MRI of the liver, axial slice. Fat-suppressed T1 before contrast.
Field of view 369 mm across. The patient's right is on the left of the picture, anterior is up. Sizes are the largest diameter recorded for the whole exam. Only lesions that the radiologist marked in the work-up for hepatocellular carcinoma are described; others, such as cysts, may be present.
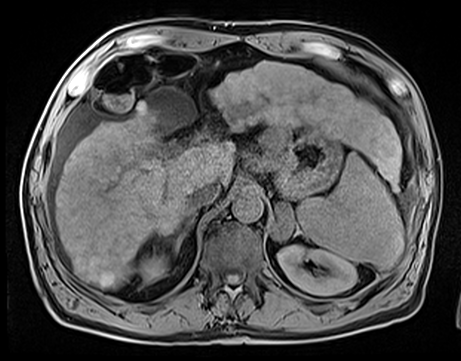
- Findings: An observation of 1.6 cm in segment VII is seen. It is brighter than the liver on pre-contrast T1.
- Impression: Reading of the full exam: LR-3, intermediate probability of malignancy. Recorded as a presumed dysplastic nodule; not diagnosed as HCC.